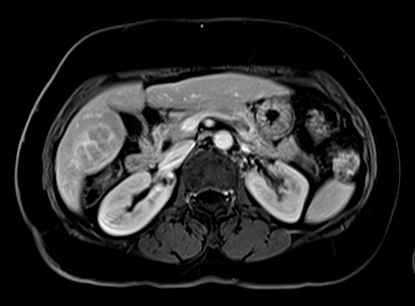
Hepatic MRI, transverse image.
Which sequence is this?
T1 fat-sat after contrast, delayed phase.
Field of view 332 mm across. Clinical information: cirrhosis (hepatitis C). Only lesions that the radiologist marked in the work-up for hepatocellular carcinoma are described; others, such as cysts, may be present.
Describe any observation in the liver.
This image shows a 47 mm mass in segment 5. It is partly darker than the liver in the delayed phase (subtle washout) and is bordered by an enhancing capsule.
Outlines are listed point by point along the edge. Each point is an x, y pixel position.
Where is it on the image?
Outline of the mass: 96,126 104,126 111,129 119,144 117,146 116,152 108,162 97,168 87,168 78,163 75,159 74,146 77,140 86,130.